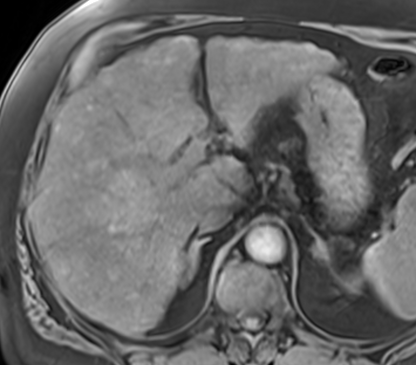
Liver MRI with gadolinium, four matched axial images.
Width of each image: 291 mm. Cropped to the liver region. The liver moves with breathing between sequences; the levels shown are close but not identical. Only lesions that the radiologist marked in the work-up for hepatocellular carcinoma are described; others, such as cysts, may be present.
1. Pre-contrast T1 with fat suppression. The lesion of 1.1 cm in segment VII cannot be told from the liver on pre-contrast T1.
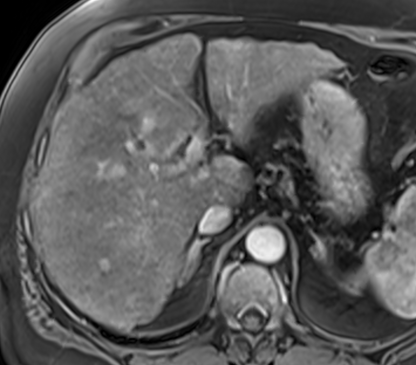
2. T1 fat-sat after contrast, arterial phase. The lesion in segment VII enhances more than the liver in the arterial phase.
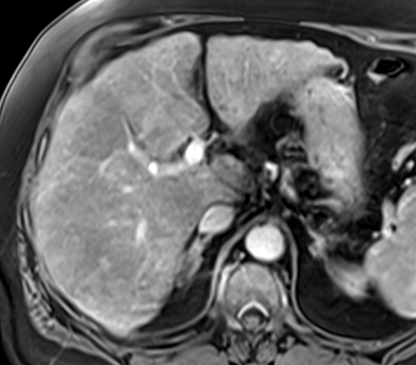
3. T1 fat-sat after contrast, portal venous phase. The lesion in segment VII remains hyperintense to the liver in the portal venous phase without washout and shows no capsule.
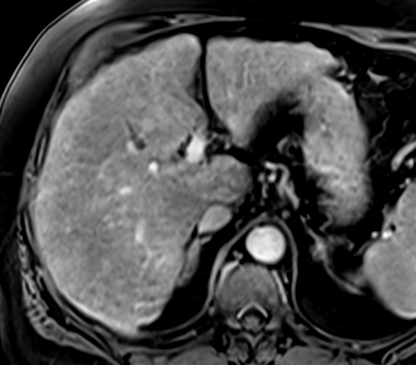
4. Fat-suppressed T1, delayed phase. The lesion in segment VII is not visible in the delayed phase.
Findings: It is small, is seen only after contrast and enhances in the arterial phase without washout, which fits nodule-like arterial phase hyperenhancement (NAPH).
Conclusion: 1.1 cm segment VII lesion. LR-3, intermediate probability of malignancy. Recorded as a presumed dysplastic nodule; not diagnosed as HCC. A further 1.4 cm segment V lesion is also in view (LR-5, HCC by imaging). Another marked finding is a lesion of 1.5 cm in segment IV (LR-4, presumed dysplastic nodule).